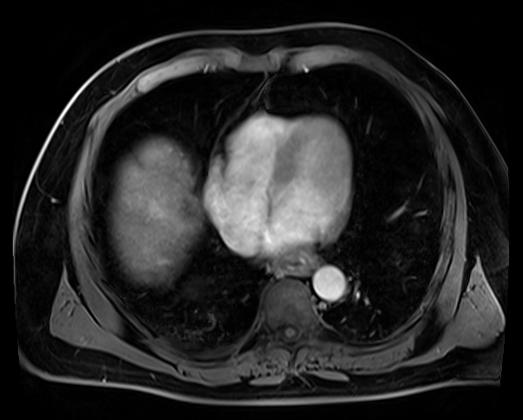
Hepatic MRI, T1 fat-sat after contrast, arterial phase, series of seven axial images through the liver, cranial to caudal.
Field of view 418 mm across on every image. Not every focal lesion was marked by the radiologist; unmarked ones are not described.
(1/7)
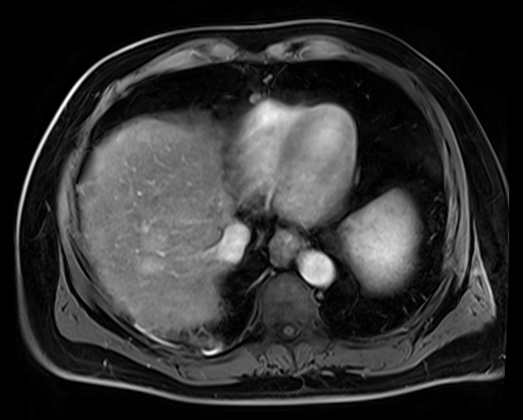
(2/7) A 26 mm lesion in segment 8 is brighter than the liver in the arterial phase.
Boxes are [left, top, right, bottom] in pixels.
Bounding box of the lesion in segment 8: [141, 228, 167, 250].
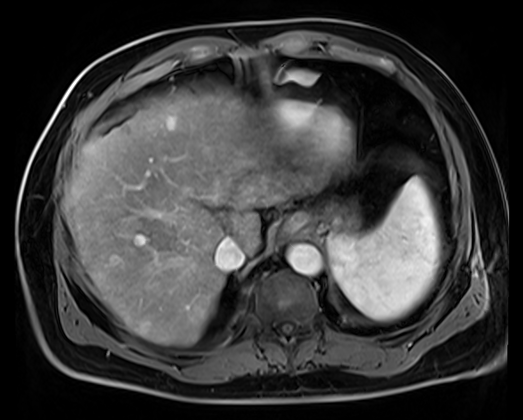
(3/7) A lesion in segment 2 is hyperenhancing in the arterial phase. Position of the lesion in segment 2: [168, 115, 175, 131].
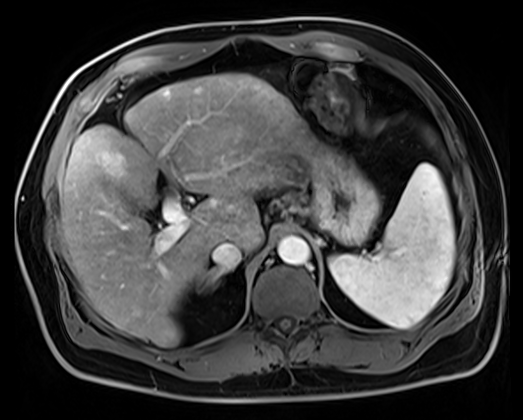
(4/7) A 32 mm segment 4 lesion is hyperenhancing in the arterial phase. Position of the lesion in segment 4: [97, 153, 126, 181].
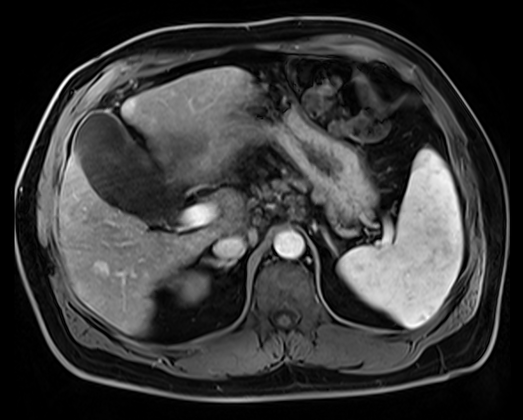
(5/7) A 21 mm segment 6 lesion is hyperenhancing in the arterial phase. Position of the lesion in segment 6: [93, 259, 109, 282].
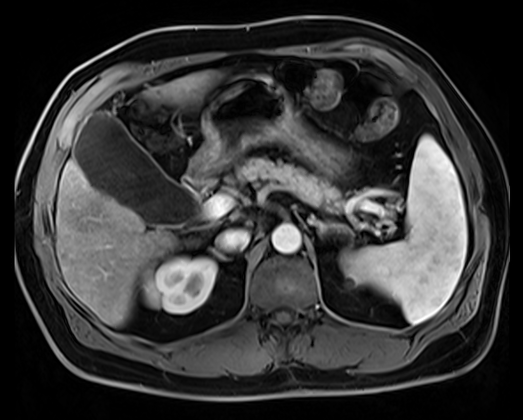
(6/7)
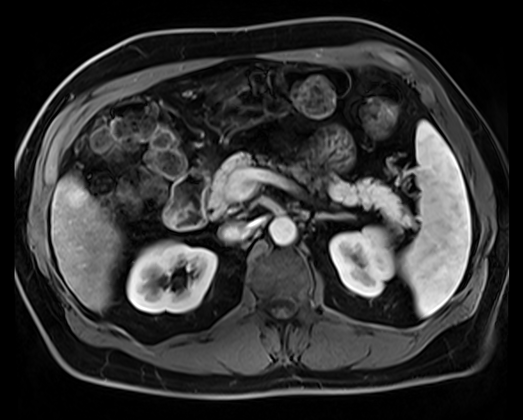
(7/7) An 18 mm lesion in segment 5 shows arterial phase hyperenhancement. The lesion in segment 5 lies within [67, 188, 87, 209].
- Impression: Marked on the whole exam (five): lesion in segment 2, LR-4, presumed dysplastic nodule; 26 mm lesion in segment 8, LR-3, presumed dysplastic nodule; 18 mm lesion in segment 5, LR-4, presumed dysplastic nodule; 21 mm segment 6 lesion, LR-3, presumed dysplastic nodule; 32 mm lesion in segment 4, LR-5, HCC by imaging. Single tumor, early stage by the Barcelona criteria. The liver is cirrhotic. The radiologist recorded moderate cirrhotic distortion and varices as a sign of portal hypertension.